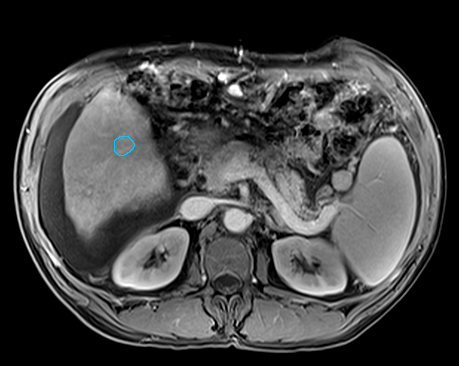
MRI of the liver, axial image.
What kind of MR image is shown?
T1 fat-sat after contrast, portal venous phase.
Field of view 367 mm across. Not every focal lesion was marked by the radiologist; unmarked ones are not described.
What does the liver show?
This image shows a 1.8 cm lesion in segment V. It is about isointense to the liver in the portal venous phase. This slice passes off its center. The radiologist also recorded an enhancing capsule in the portal venous phase. Washout in the portal venous phase was recorded for this lesion and is subtle at most on this image.
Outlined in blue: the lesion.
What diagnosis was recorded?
Reading of the full exam: LI-RADS LR-5. Diagnosed as hepatocellular carcinoma on imaging.